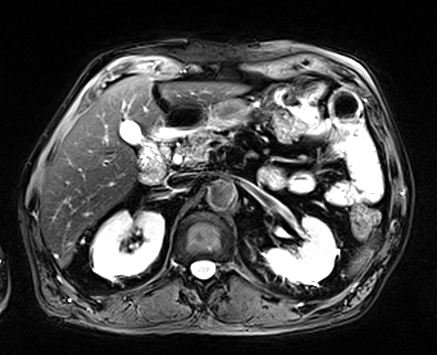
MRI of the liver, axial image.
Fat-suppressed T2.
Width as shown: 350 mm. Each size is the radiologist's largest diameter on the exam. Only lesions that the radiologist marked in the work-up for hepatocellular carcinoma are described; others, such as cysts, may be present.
- Impression: No hepatocellular carcinoma was diagnosed in this patient. No cirrhosis was recorded.
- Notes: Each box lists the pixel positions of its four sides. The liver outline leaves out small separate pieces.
Bounding box of the liver: left=42, top=78, right=159, bottom=265. Another part of it: left=160, top=85, right=246, bottom=102.